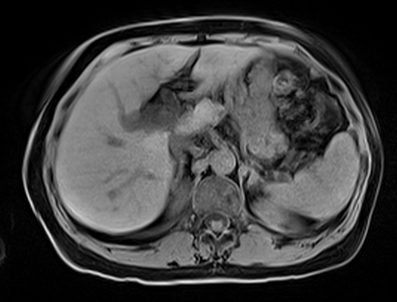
MRI of the liver, transverse image.
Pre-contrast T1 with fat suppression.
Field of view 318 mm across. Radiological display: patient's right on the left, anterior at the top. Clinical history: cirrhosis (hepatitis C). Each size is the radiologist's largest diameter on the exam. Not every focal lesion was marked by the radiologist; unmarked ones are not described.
Description: 14 mm segment VI nodule. It is hypointense on pre-contrast T1.
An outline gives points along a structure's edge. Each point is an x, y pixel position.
The outline of the nodule runs through 115,189 119,190 119,193 112,200 110,200 108,191.